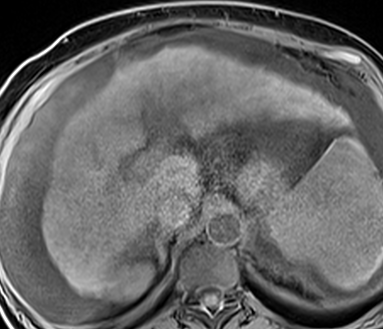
MRI abdomen, liver protocol with gadolinium, eight axial images at one level of the liver.
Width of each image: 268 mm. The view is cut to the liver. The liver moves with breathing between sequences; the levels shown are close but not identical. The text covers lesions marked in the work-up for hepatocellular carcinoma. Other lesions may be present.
(1/8) Fat-suppressed T1 before contrast. The 15 mm observation in segment 6 cannot be told from the liver on pre-contrast T1.
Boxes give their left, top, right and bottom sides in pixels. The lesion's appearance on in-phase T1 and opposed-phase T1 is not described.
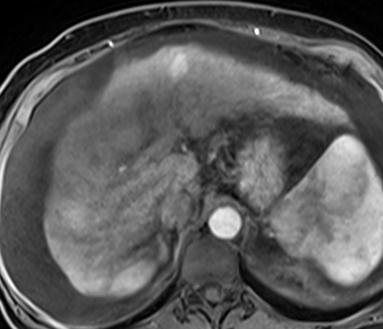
(2/8) Arterial phase T1 with fat suppression. The observation in segment 6 is hyperenhancing in the arterial phase. Bounding box of the observation in segment 6: left=70, top=210, right=83, bottom=226.
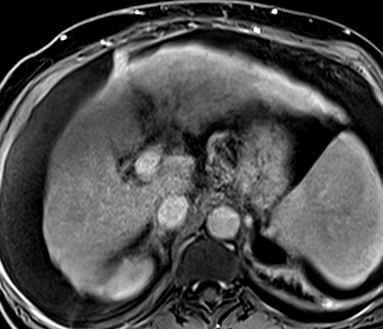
(3/8) Portal venous phase T1 with fat suppression. The observation in segment 6 shows washout in the portal venous phase and shows no capsule. Position of the observation in segment 6: left=69, top=207, right=86, bottom=221.
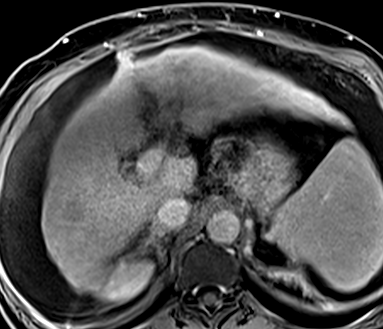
(4/8) Fat-suppressed T1, delayed phase. The observation in segment 6 washes out in the delayed phase. Position of the observation in segment 6: left=63, top=201, right=84, bottom=220.
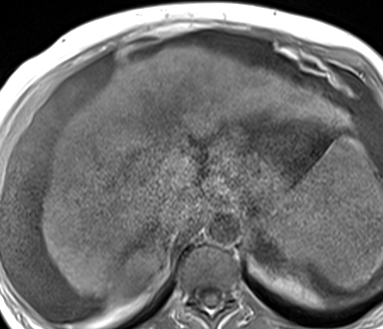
(5/8) T1 in-phase.
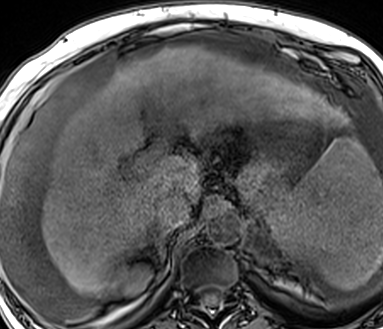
(6/8) T1 out-of-phase.
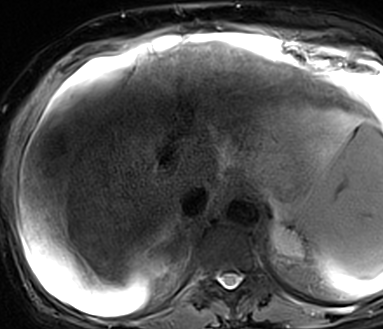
(7/8) Fat-suppressed T2. The observation in segment 6 is not visible on T2.
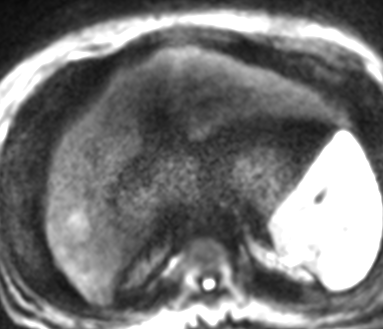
(8/8) Diffusion-weighted, high b-value, b800. The observation in segment 6 has high signal on high b-value diffusion. Bounding box of the observation in segment 6: left=68, top=213, right=89, bottom=237.
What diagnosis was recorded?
15 mm segment 6 observation. Major LI-RADS features recorded: arterial phase hyperenhancement and washout. LR-5 (definitely HCC). Diagnosed as hepatocellular carcinoma on imaging. A further 18 mm segment 3 observation is also in view (LR-5, HCC by imaging).